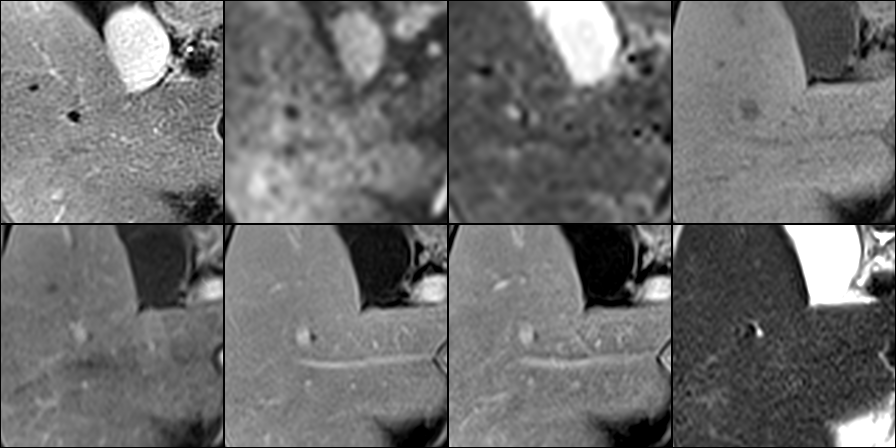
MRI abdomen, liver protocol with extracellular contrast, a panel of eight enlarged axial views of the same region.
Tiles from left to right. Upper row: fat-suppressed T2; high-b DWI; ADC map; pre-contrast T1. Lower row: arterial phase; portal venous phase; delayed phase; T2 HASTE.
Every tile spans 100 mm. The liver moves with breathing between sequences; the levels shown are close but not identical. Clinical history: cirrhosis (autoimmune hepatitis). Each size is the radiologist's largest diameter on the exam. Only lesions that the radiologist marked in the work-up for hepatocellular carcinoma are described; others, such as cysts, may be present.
- Impression: No hepatocellular carcinoma was diagnosed in this patient.